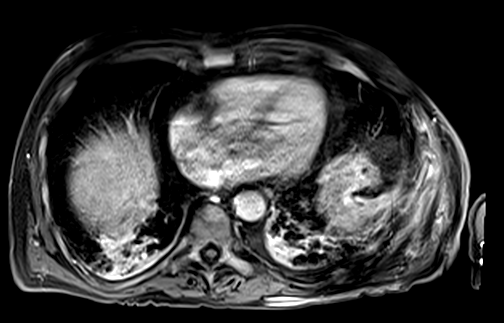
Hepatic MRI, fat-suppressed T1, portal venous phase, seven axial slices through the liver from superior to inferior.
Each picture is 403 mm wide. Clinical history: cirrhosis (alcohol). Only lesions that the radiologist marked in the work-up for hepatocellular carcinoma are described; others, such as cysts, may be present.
Image 1 of 7
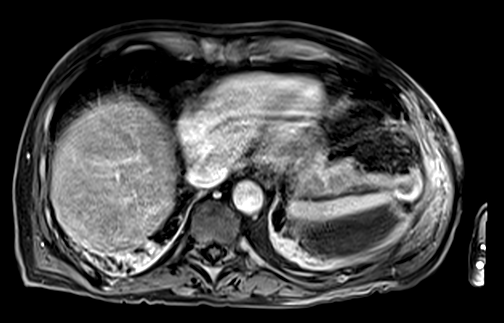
Image 2 of 7
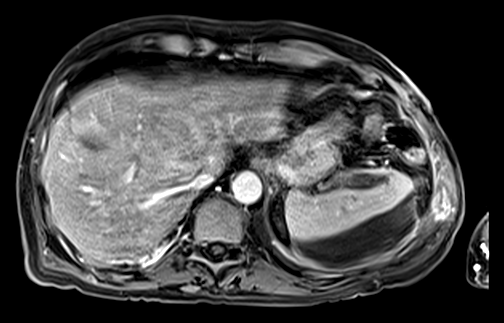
Image 3 of 7
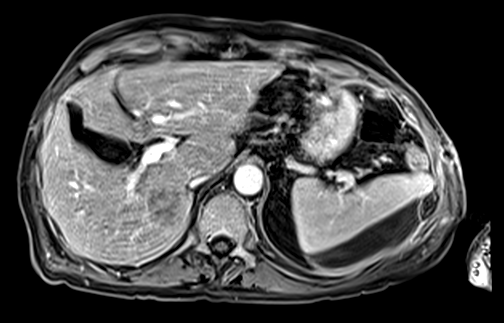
Image 4 of 7: A 35 mm lesion in segment VII is darker than the liver in the portal venous phase (washout) and is bordered by an enhancing capsule.
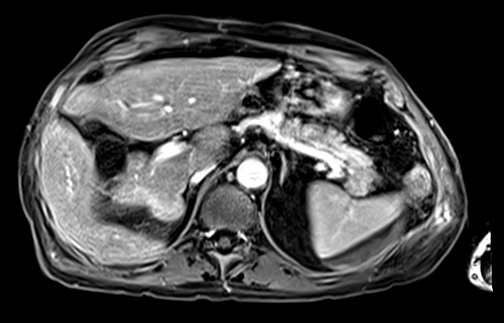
Image 5 of 7: The lesion is seen again.
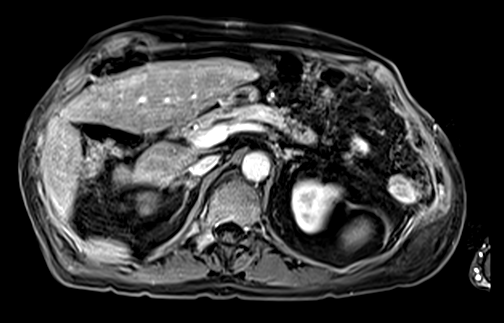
Image 6 of 7
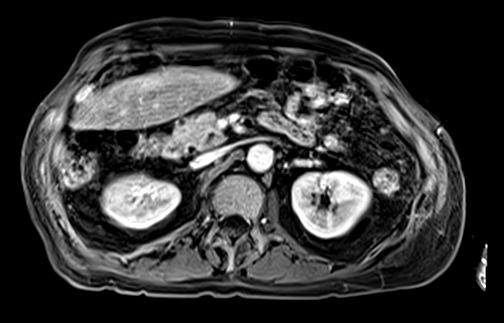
Image 7 of 7
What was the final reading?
One lesion marked on this exam: 35 mm lesion in segment VII, LR-5, biopsy-proven HCC. The radiologist recorded moderate cirrhotic distortion.